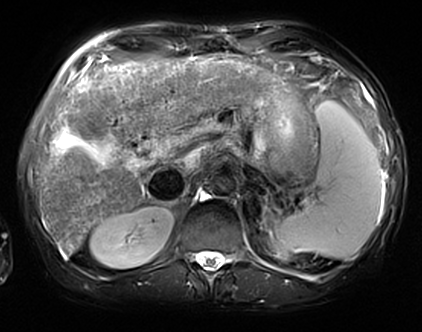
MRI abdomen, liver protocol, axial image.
T2 fat-sat.
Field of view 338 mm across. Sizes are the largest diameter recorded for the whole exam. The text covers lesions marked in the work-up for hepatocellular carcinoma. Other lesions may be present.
Findings: A 2.9 cm segment V lesion is seen. It has nearly the same signal as the liver on T2.
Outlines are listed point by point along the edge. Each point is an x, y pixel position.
The outline of the lesion runs through 75,150 83,151 88,157 88,161 94,168 90,174 71,173 65,167 63,159 66,153 68,151.
IMPRESSION: Reading of the full exam: LI-RADS category LR-5 (definitely HCC). Tissue diagnosis: well differentiated HCC.